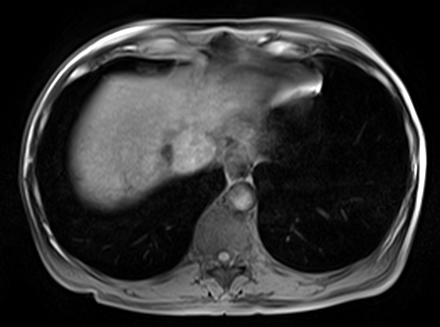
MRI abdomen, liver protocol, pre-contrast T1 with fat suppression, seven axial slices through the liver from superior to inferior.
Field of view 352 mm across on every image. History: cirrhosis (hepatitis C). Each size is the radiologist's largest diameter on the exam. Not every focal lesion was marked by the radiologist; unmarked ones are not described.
1.
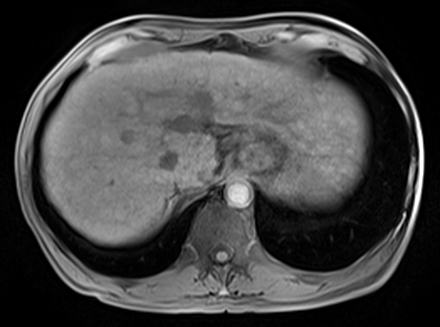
2. An observation of 17 mm in segment 1 has nearly the same signal as the liver on pre-contrast T1.
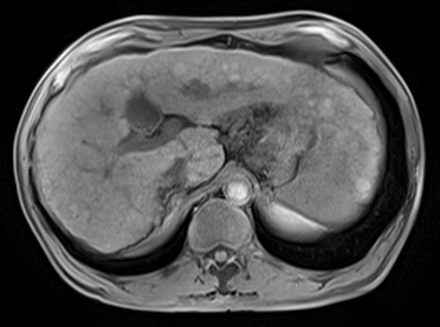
3.
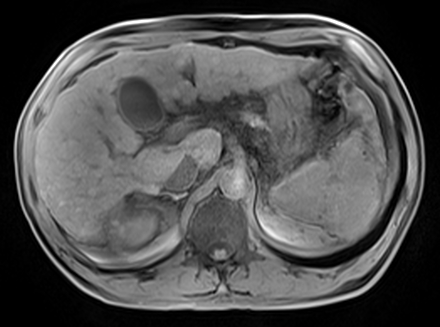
4.
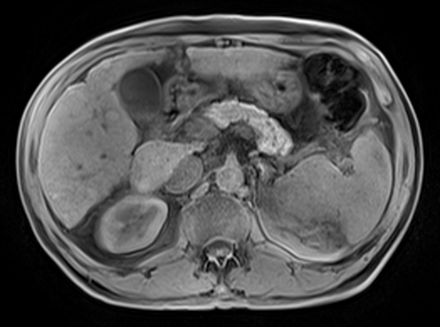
5.
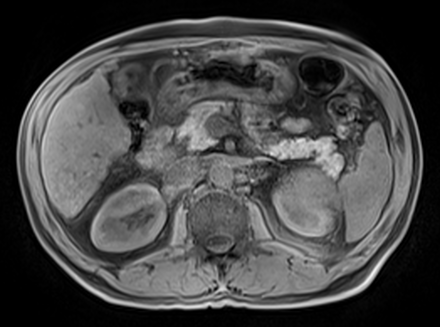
6.
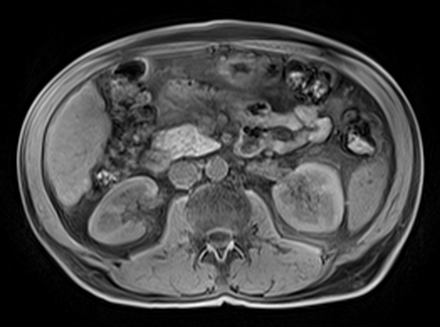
7.
The 15 mm segment 7 observation cannot be told from the liver on pre-contrast T1. Marked on the whole exam (two): observation of 17 mm in segment 1, LR-5, HCC by imaging; 15 mm segment 7 observation, LR-5, HCC by imaging. Multiple tumors, early stage by the Barcelona criteria. The radiologist recorded moderate cirrhotic distortion, a nodular contour and varices as a sign of portal hypertension.